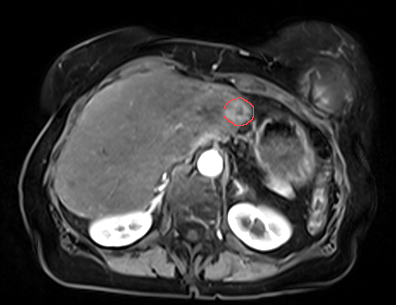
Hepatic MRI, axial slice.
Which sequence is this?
Fat-suppressed T1, arterial phase.
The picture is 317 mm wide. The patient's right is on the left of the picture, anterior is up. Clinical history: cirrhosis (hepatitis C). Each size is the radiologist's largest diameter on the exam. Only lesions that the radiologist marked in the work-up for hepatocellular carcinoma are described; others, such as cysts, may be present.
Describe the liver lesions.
There is a 32 mm observation in the liver. It shows arterial phase hyperenhancement. This slice passes off its center.
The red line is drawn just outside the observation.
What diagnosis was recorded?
Reading of the full exam: LI-RADS category LR-5 (definitely HCC). Tissue diagnosis: moderately differentiated HCC.